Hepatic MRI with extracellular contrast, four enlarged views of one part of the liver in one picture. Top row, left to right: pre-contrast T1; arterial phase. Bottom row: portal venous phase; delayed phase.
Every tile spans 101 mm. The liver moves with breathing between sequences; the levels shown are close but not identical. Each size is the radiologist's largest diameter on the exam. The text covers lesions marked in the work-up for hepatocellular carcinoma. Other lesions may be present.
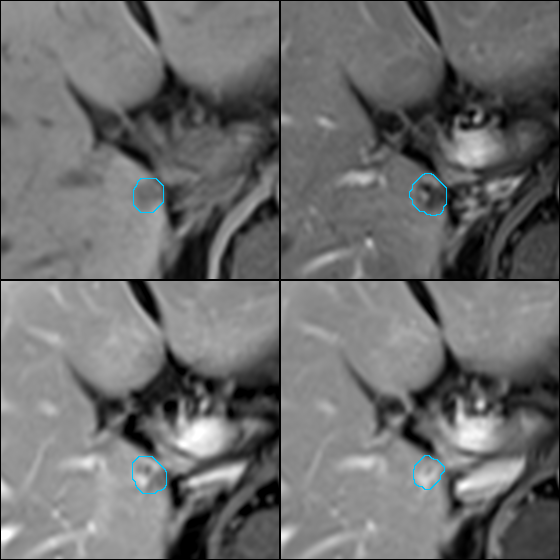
Findings: This image shows a 14 mm lesion in segment 5. It has low signal on pre-contrast T1. It is darker than the liver in the arterial phase. It is darker than the liver in the portal venous phase. It stays brighter than the liver in the delayed phase (no washout) and has no enhancing capsule.
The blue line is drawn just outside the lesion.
Impression: Lesion of 14 mm in segment 5. LI-RADS LR-2. Recorded as a hemangioma.